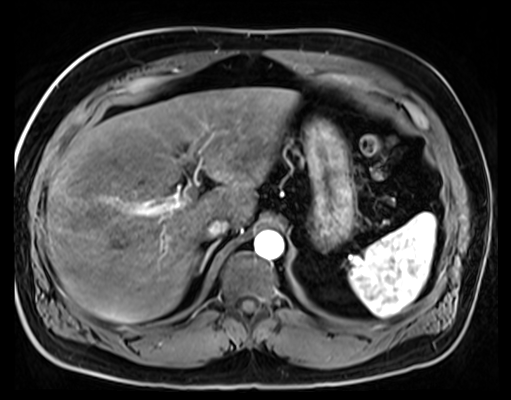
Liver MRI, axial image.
T1 fat-sat after contrast, arterial phase.
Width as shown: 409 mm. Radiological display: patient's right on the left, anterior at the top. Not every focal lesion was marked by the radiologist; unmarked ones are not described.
No hepatocellular carcinoma was diagnosed in this patient. Chronic liver disease without cirrhosis.
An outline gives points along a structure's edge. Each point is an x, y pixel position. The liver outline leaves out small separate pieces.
The liver's border passes through 252,88 276,89 292,92 296,96 295,103 272,143 262,176 252,184 232,183 220,180 210,172 201,169 189,173 183,192 193,200 198,201 212,191 223,188 237,188 248,191 256,198 256,206 248,222 235,228 233,227 232,221 229,217 219,216 212,219 203,228 198,237 196,249 177,296 167,308 161,311 132,319 114,318 99,312 97,309 83,301 74,293 61,272 55,257 52,236 52,188 56,171 66,152 90,132 130,112 198,94.